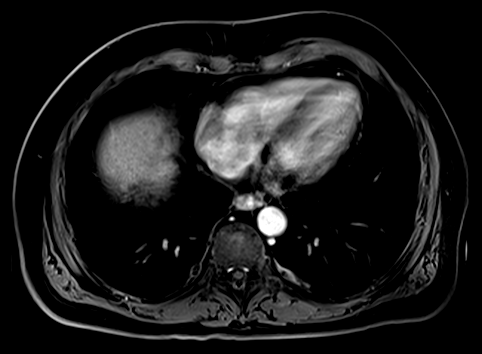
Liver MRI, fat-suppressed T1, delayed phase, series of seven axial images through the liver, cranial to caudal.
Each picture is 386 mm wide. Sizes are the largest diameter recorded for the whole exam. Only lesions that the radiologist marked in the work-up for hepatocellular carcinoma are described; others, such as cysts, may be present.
Image 1 of 7
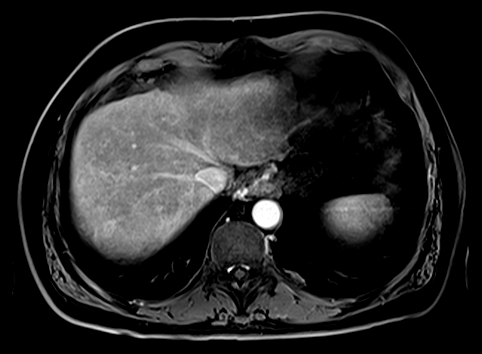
Image 2 of 7: A 12 mm segment IV observation is about isointense to the liver in the delayed phase and has an enhancing capsule.
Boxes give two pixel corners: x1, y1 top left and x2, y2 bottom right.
Position of the observation in segment IV: x1=168 y1=111 x2=178 y2=123.
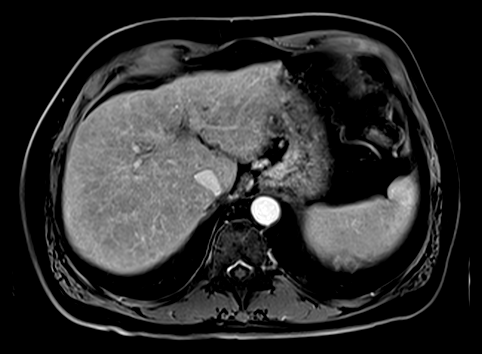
Image 3 of 7
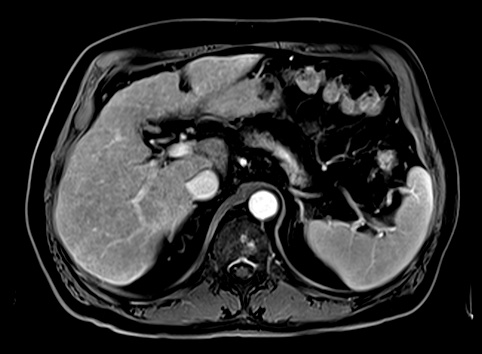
Image 4 of 7: A 10 mm observation in segment III is about isointense to the liver in the delayed phase and is bordered by an enhancing capsule. Bounding box of the observation in segment III: x1=196 y1=84 x2=204 y2=92.
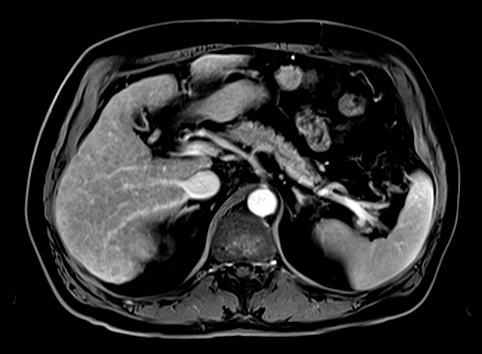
Image 5 of 7
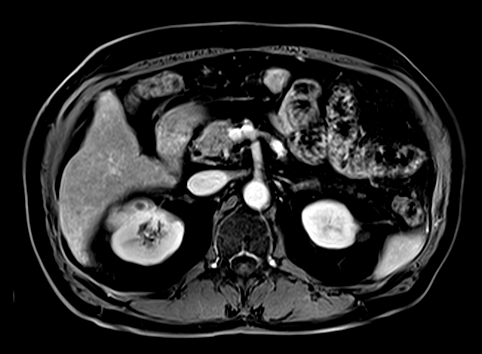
Image 6 of 7
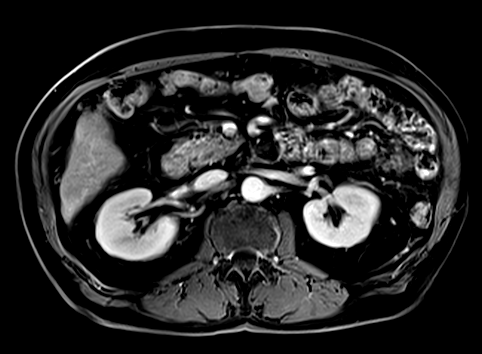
Image 7 of 7
FINDINGS: The 9 mm observation in segment VIII has no correlate in the delayed phase.
Conclusion: Three lesions marked on this exam: 10 mm segment III observation, LR-5, HCC by imaging; observation of 9 mm in segment VIII, LR-3, presumed dysplastic nodule; 12 mm segment IV observation, LR-5, HCC by imaging. Recorded pattern: multiple tumors; Barcelona criteria: early stage. Background: cirrhosis. The radiologist recorded extensive cirrhotic distortion, a nodular contour and varices as a sign of portal hypertension.